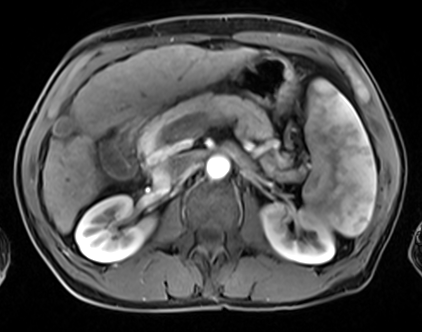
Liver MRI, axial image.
Fat-suppressed T1, arterial phase.
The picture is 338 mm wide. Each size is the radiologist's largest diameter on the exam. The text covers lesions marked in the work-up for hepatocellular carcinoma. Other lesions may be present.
Reading: This image shows a lesion of 29 mm in segment V. It is hyperintense in the arterial phase. This slice passes off its center.
Conclusion: On the whole exam it was read as LI-RADS LR-5. Tissue diagnosis: well differentiated HCC.